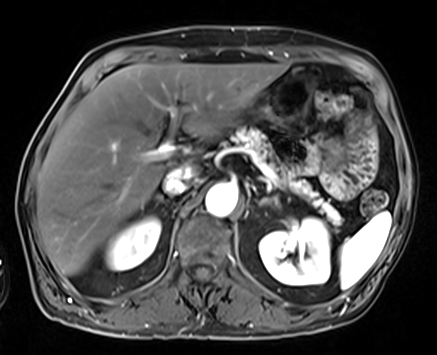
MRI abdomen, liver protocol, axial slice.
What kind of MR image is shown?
T1 fat-sat after contrast, arterial phase.
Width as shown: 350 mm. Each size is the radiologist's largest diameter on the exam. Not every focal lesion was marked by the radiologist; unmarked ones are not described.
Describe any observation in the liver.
No hepatocellular carcinoma was diagnosed in this patient. No cirrhosis was recorded.